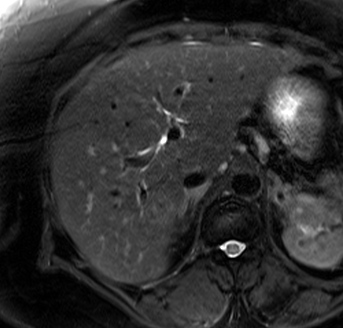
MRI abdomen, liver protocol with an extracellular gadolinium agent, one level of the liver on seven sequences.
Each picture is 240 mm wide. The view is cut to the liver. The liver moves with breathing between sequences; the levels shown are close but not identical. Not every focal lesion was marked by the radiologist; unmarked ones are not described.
1. T2 fat-sat. An observation of 30 mm in segment VII is mildly hyperintense on T2.
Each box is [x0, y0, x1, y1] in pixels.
Position of the observation: [147, 193, 172, 222].
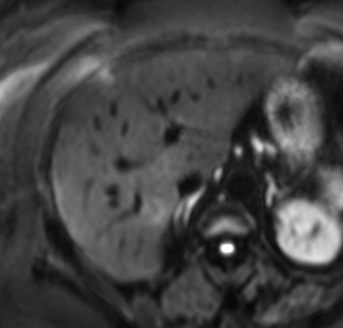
2. Diffusion-weighted, high b-value (b = 600 s/mm²). The observation is mildly hyperintense on high b-value diffusion. Position of the observation: [144, 200, 162, 222].
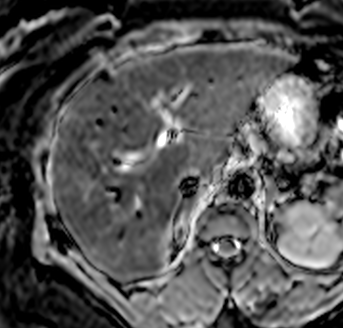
3. Apparent diffusion coefficient map. The observation is not visible on the ADC map.
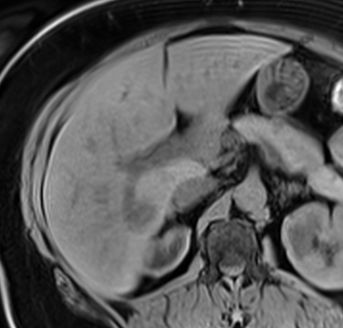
4. Fat-suppressed T1 before contrast. The observation has low signal on pre-contrast T1. The observation lies within [129, 208, 157, 236].
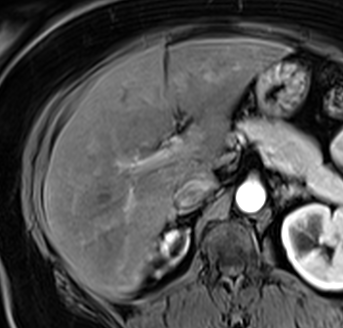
5. Arterial phase T1 with fat suppression. The observation enhances slightly more than the liver in the arterial phase. The observation lies within [137, 199, 165, 234].
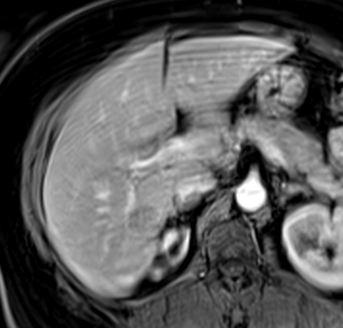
6. T1 fat-sat after contrast, portal venous phase. The observation shows washout in the portal venous phase. Position of the observation: [129, 206, 159, 234].
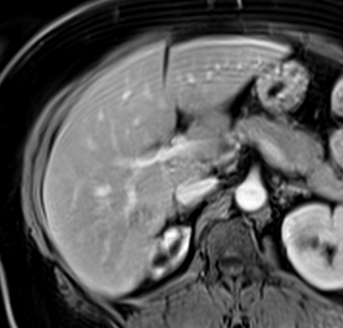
7. Delayed phase T1 with fat suppression. The observation shows washout in the delayed phase. Bounding box of the observation: [129, 206, 151, 234].
Description: These views pass off its widest part.
Summary: Observation of 30 mm in segment VII. Further features on the exam: fat in the lesion. LI-RADS category LR-5 (definitely HCC). Tissue diagnosis: well differentiated HCC.